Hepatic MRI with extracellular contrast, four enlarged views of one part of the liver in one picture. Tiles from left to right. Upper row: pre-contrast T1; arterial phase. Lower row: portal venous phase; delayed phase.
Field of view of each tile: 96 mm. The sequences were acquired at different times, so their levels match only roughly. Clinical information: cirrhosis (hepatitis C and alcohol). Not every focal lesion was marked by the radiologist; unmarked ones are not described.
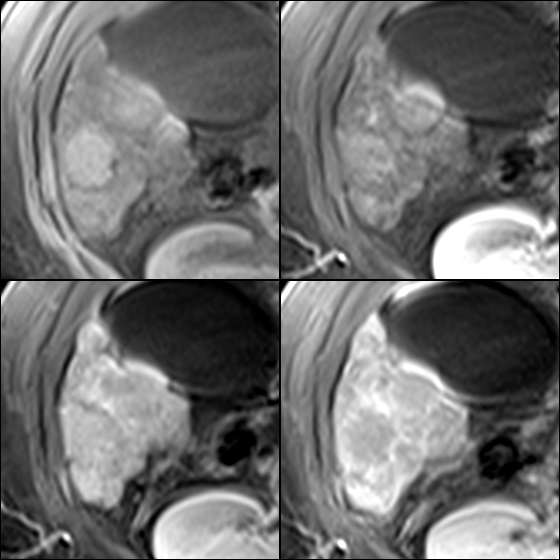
A 21 mm observation in segment 6 is seen. It is brighter than the liver on pre-contrast T1. It is visible in the arterial phase. It washes out in the delayed phase. It has no correlate in the portal venous phase. Major features: arterial phase hyperenhancement and washout. LI-RADS category LR-5 (definitely HCC). HCC by imaging criteria. A further 18 mm observation in segment 6 is also in view (LR-5, HCC by imaging).